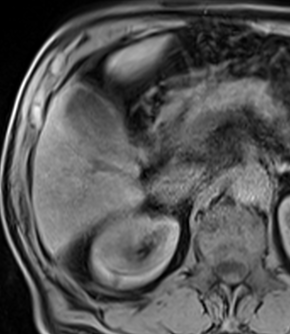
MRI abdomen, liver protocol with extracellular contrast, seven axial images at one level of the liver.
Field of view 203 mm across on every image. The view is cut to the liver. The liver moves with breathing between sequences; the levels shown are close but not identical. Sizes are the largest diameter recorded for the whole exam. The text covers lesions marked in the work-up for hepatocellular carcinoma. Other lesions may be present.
Image 1 of 7: Fat-suppressed T1 before contrast. A mass of 30 mm in segment 5 is about isointense to the liver on pre-contrast T1.
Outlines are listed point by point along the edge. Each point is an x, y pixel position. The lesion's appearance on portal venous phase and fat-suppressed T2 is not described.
The outline of the mass runs through (68, 175) (75, 176) (80, 181) (81, 198) (77, 200) (64, 200) (59, 197) (59, 180).
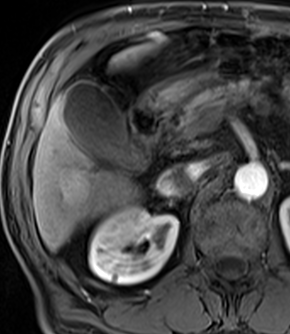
Image 2 of 7: Fat-suppressed T1, arterial phase. The mass shows arterial phase hyperenhancement. Outline of the mass: (64, 169) (69, 169) (83, 176) (90, 187) (86, 203) (75, 209) (67, 207) (64, 204) (64, 198) (60, 188) (60, 173).
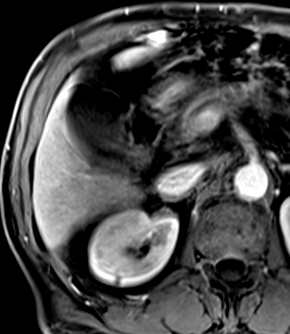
Image 3 of 7: Fat-suppressed T1, portal venous phase.
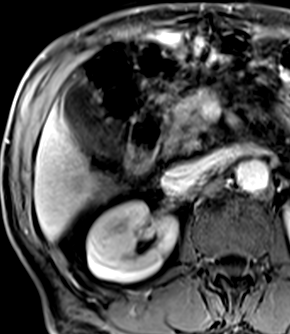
Image 4 of 7: T1 fat-sat after contrast, delayed phase. The mass shows washout in the delayed phase. The outline of the mass runs through (75, 171) (84, 172) (88, 178) (89, 187) (84, 192) (74, 192) (70, 188) (70, 175).
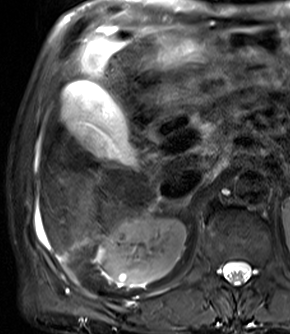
Image 5 of 7: Fat-suppressed T2.
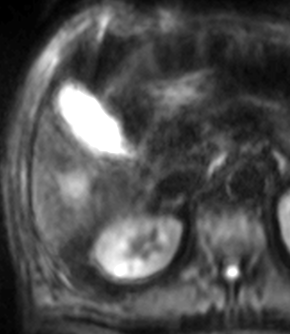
Image 6 of 7: Diffusion-weighted, high b-value (b = 600). The mass is brighter than the liver on high b-value diffusion. The outline of the mass runs through (75, 169) (81, 169) (89, 180) (89, 198) (87, 204) (83, 208) (69, 206) (63, 201) (60, 195) (63, 179).
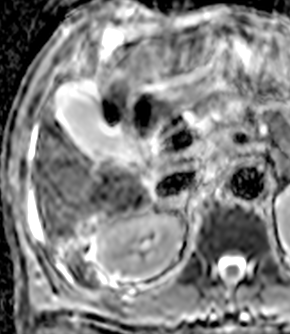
Image 7 of 7: Apparent diffusion coefficient map. The mass is visible on the ADC map. The outline of the mass runs through (69, 175) (78, 175) (86, 182) (86, 193) (80, 202) (65, 202) (62, 199) (63, 184).
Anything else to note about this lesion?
These views pass off its widest part.
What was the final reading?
Mass of 30 mm in segment 5. Major features: arterial phase hyperenhancement and washout. LR-5 (definitely HCC). HCC by imaging criteria.